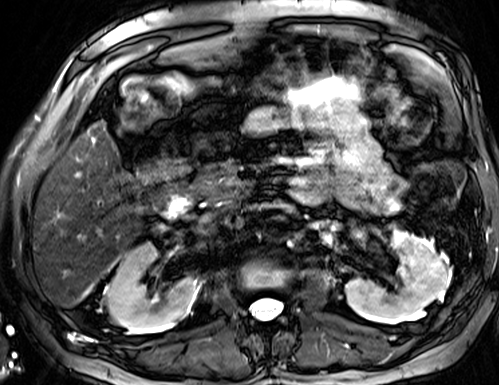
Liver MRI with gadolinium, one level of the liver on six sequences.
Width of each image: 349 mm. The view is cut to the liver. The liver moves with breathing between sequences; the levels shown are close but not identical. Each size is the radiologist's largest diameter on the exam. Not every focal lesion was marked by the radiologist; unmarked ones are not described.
Image 1: T2 fat-sat.
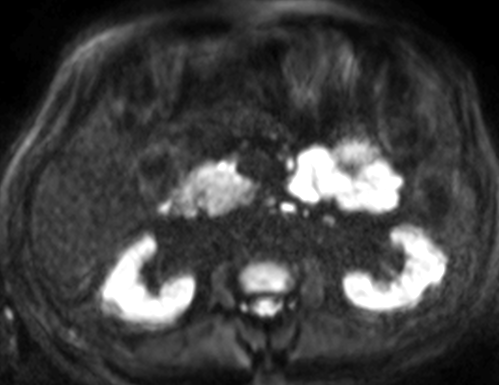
Image 2: Diffusion-weighted, high b-value, b600.
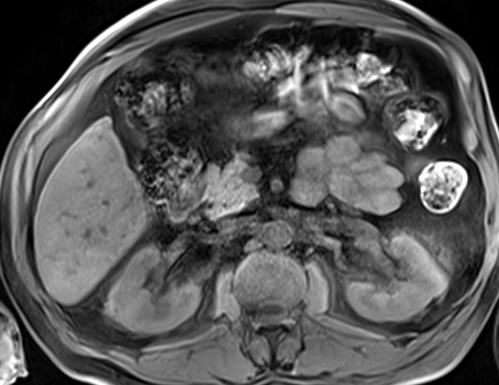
Image 3: Pre-contrast T1 with fat suppression.
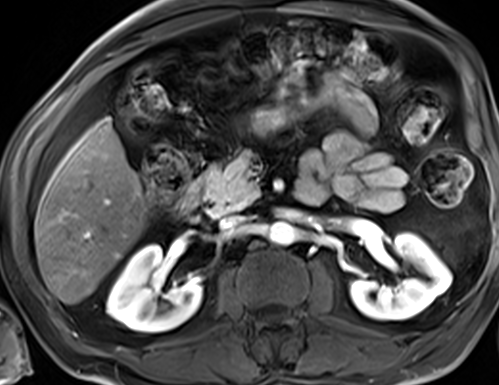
Image 4: Fat-suppressed T1, arterial phase.
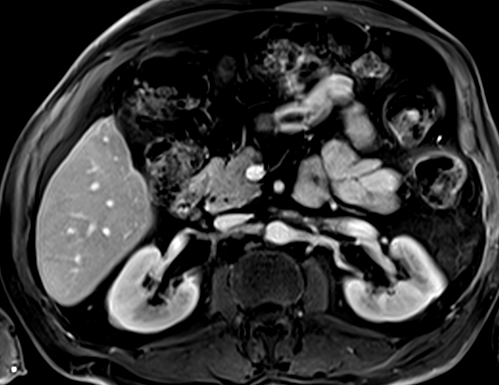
Image 5: T1 fat-sat after contrast, portal venous phase.
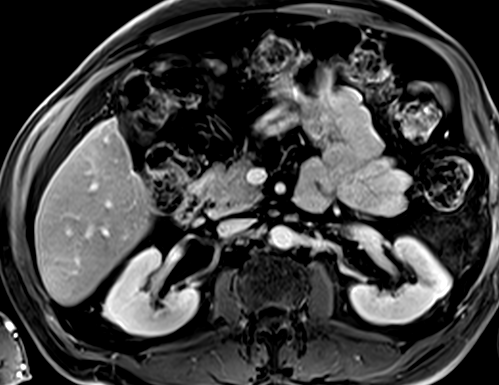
Image 6: Fat-suppressed T1, delayed phase.
Summary: This patient had no HCC. Known cirrhosis.